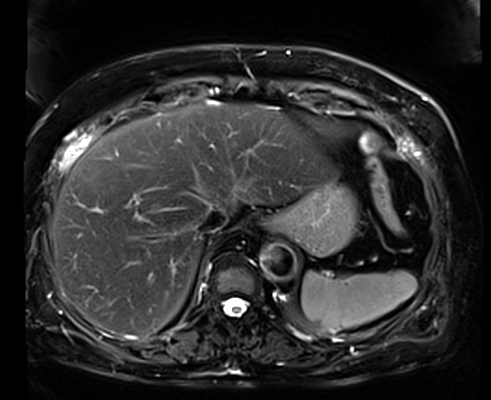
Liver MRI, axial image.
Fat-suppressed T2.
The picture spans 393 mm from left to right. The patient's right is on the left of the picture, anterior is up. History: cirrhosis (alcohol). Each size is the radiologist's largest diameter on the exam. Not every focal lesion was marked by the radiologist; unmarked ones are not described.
This image shows an observation of 13 mm in segment 8. It is slightly brighter than the liver on T2.
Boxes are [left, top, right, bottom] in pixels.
Bounding box of the observation: [150, 204, 160, 214]. Reading of the full exam: LI-RADS category LR-5 (definitely HCC). HCC by imaging criteria.